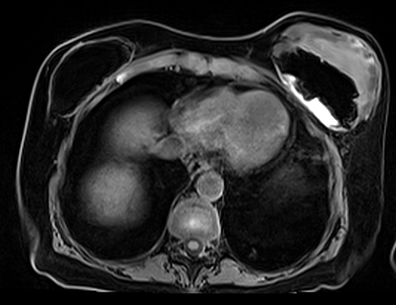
MRI of the liver, fat-suppressed T1 before contrast, series of seven axial images through the liver, cranial to caudal.
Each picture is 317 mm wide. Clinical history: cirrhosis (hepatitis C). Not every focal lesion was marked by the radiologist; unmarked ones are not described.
Image 1 of 7
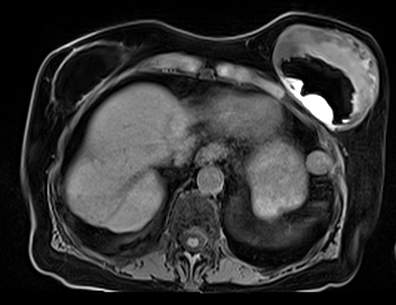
Image 2 of 7
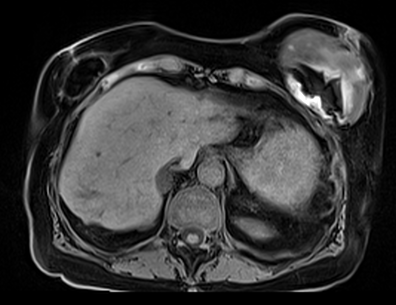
Image 3 of 7
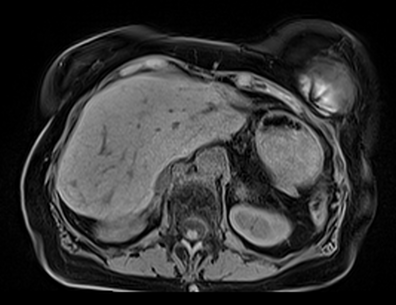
Image 4 of 7
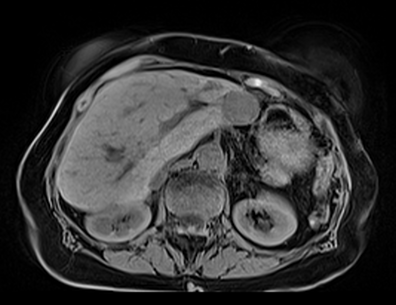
Image 5 of 7: An observation of 32 mm in the liver is darker than the liver on pre-contrast T1.
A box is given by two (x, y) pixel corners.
Position of the observation: (222, 92)-(259, 123).
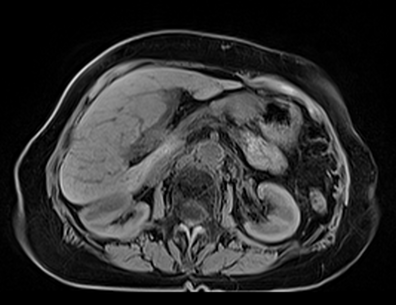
Image 6 of 7: The observation is seen again. The observation lies within (228, 95)-(254, 117).
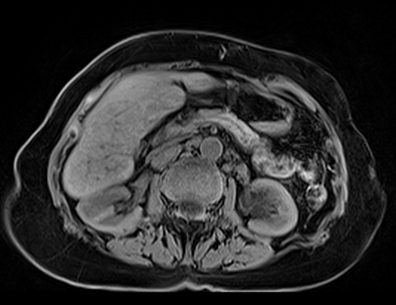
Image 7 of 7
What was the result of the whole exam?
Marked on the whole exam (one): 32 mm observation in the liver, LR-5, biopsy-proven HCC. Single tumor, early stage by the Barcelona criteria. The radiologist recorded mild cirrhotic distortion.